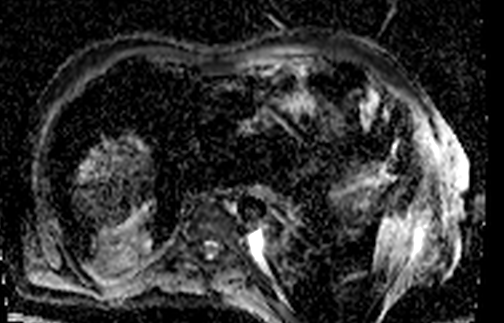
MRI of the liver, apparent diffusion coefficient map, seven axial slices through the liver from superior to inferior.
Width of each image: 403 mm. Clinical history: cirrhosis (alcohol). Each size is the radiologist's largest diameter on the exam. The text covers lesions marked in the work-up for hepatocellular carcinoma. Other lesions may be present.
1.
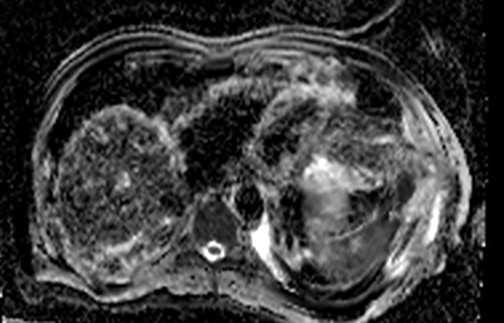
2.
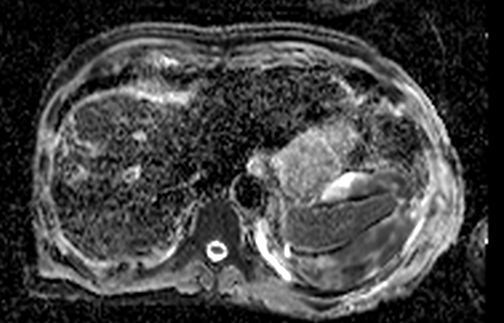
3.
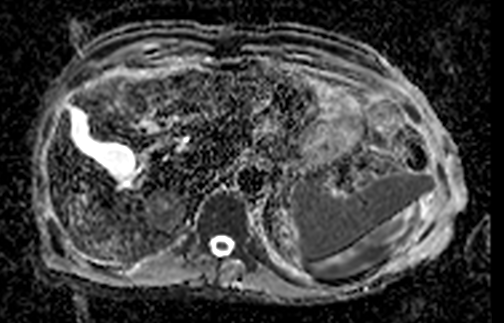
4. A mass of 35 mm in segment 7 is bright on the ADC map.
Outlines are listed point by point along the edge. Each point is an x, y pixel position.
The outline of the mass runs through 157,191 171,193 180,199 185,207 183,218 172,230 162,230 155,227 149,216 149,207 146,204 146,200.
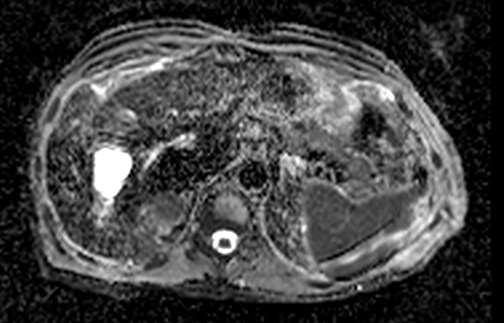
5. The mass is seen again. Outline of the mass: 161,193 173,193 183,200 183,212 176,219 163,219 158,216 154,210 154,200.
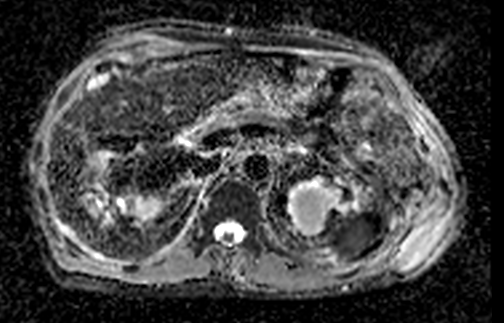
6.
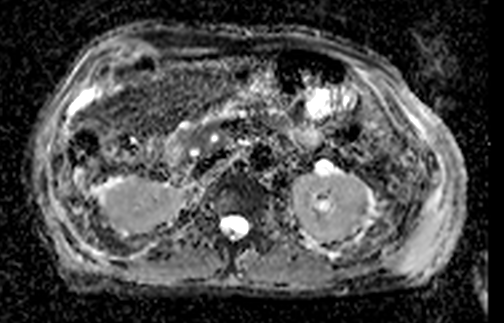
7.
Impression: One lesion marked on this exam: 35 mm mass in segment 7, LR-5, biopsy-proven HCC. Background liver as recorded for the exam: moderate cirrhotic distortion.